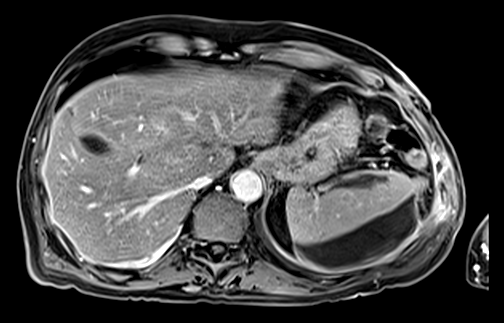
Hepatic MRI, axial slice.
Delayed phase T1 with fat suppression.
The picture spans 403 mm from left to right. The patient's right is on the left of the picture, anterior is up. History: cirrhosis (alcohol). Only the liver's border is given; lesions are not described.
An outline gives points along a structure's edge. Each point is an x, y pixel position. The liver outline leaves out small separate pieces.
The outline of the liver runs through 157,73 281,73 288,83 291,102 289,104 285,121 273,136 238,142 230,147 231,157 229,162 222,168 222,171 216,178 214,184 197,199 184,225 173,237 170,237 165,241 161,241 152,249 131,259 95,259 93,257 78,254 68,244 45,210 45,146 49,140 49,133 55,126 58,110 61,104 80,86 95,79 145,76 147,74.